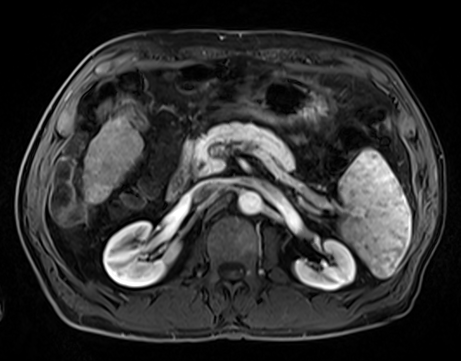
MRI abdomen, liver protocol, axial slice.
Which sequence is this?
Arterial phase T1 with fat suppression.
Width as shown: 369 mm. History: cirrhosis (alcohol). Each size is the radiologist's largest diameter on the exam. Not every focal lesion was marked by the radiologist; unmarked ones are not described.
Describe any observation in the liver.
A lesion of 23 mm in segment VI is seen. It is hyperenhancing in the arterial phase.
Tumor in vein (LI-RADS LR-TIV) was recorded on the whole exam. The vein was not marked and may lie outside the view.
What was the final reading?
Recorded as hepatocellular carcinoma.